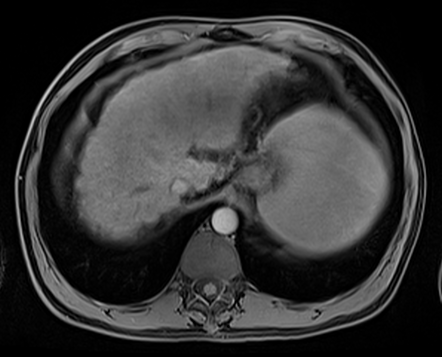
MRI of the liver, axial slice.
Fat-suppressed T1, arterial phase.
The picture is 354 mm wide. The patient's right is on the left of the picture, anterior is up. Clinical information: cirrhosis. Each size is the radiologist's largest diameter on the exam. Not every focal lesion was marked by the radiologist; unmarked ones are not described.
No hepatocellular carcinoma was diagnosed in this patient.